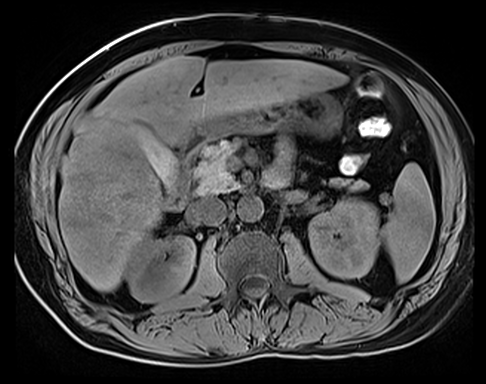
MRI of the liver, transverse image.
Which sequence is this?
Pre-contrast T1 with fat suppression.
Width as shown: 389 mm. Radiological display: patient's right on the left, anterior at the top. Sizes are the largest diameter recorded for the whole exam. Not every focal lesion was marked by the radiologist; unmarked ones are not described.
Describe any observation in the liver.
This patient had no HCC. Known cirrhosis.